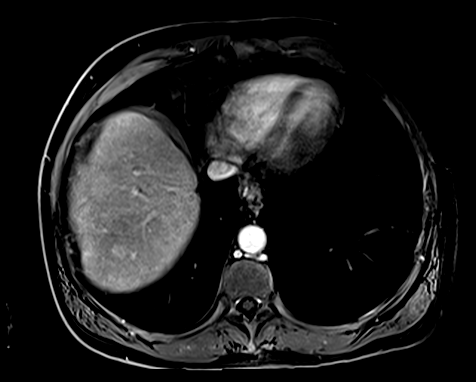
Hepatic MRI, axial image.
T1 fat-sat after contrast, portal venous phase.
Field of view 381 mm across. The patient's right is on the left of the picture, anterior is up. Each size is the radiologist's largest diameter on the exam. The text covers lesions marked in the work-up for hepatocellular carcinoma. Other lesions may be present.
There is a 13 mm segment 7 nodule. It shows no washout in the portal venous phase and has no enhancing capsule.
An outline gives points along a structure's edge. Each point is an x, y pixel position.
The outline of the nodule runs through 114,246 120,246 122,248 122,258 120,258 113,251. On the whole exam it was read as LI-RADS LR-2. Recorded as a hemangioma.